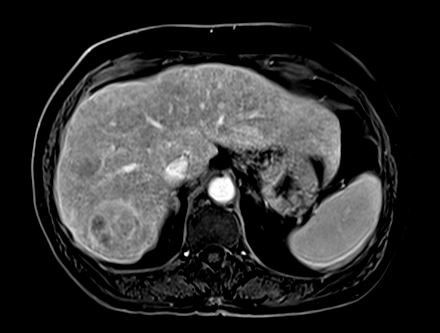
Hepatic MRI, transverse image.
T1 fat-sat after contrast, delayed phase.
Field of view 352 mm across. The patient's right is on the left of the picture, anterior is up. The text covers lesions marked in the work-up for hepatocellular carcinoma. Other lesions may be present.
Reading: There is a mass of 30 mm in segment VII. It shows washout in the delayed phase. An enhancing capsule in the delayed phase was recorded for this lesion.